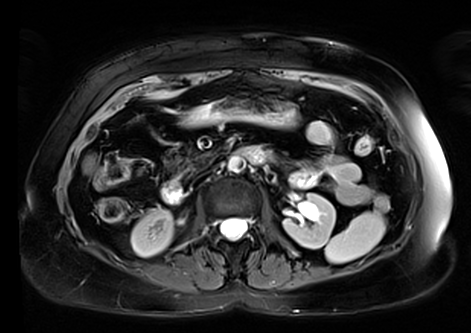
Liver MRI, axial slice.
T2 with fat suppression.
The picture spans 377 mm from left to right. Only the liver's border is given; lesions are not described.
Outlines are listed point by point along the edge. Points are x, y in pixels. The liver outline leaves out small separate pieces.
The outline of the liver runs through 90,154 93,156 94,162 90,173 87,173 83,169 83,162 85,157.